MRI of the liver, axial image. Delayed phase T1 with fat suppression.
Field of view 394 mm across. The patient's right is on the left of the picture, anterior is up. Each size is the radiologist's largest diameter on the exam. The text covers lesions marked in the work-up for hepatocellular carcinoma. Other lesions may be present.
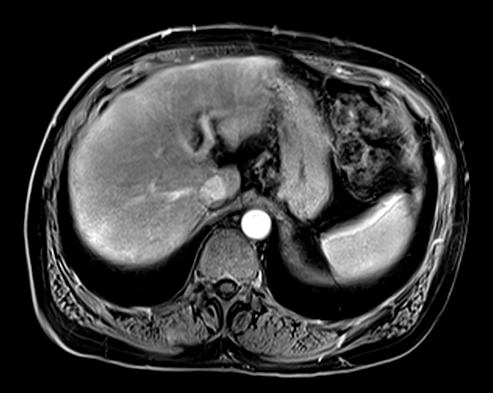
Findings: There is a 3.5 cm segment 8 observation. It is brighter than the liver in the delayed phase and shows no capsule. It is cut away from its widest part here. Washout in the delayed phase was recorded for this lesion but is not obvious on this image.
Conclusion: Reading of the full exam: LI-RADS LR-5. Biopsy: well differentiated hepatocellular carcinoma.